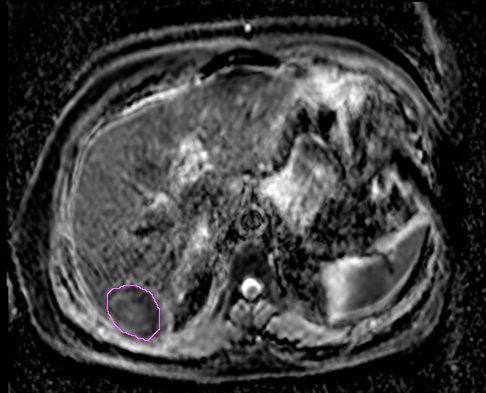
Liver MRI, transverse image.
Apparent diffusion coefficient map.
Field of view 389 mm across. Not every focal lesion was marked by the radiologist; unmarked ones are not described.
- Findings: A lesion of 50 mm in segments VI and VII is seen. It is visible on the ADC map.
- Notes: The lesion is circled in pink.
- Impression: With all sequences, the radiologist's category is LI-RADS category LR-5 (definitely HCC). HCC by imaging criteria.